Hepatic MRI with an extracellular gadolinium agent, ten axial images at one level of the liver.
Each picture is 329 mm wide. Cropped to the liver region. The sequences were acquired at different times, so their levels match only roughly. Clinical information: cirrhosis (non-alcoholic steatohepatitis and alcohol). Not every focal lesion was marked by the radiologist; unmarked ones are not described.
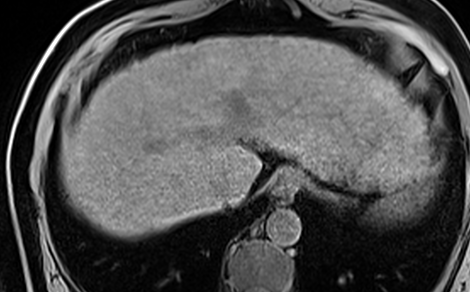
Image 1: Fat-suppressed T1 before contrast.
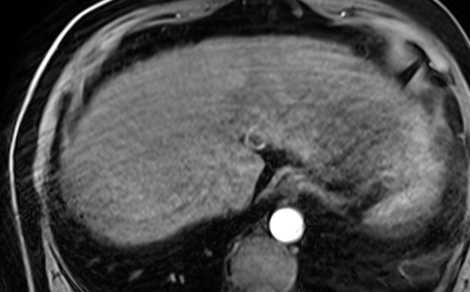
Image 2: First of three arterial acquisitions.
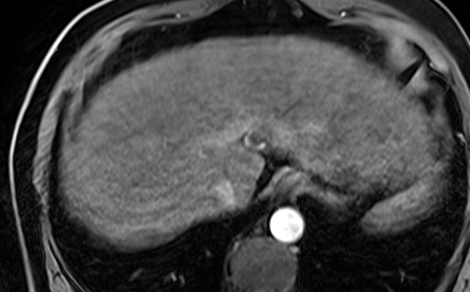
Image 3: Arterial phase, second of three in one breath-hold.
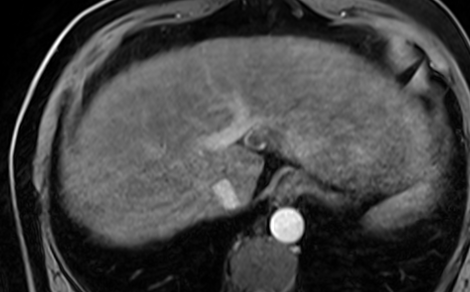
Image 4: Third of three arterial acquisitions.
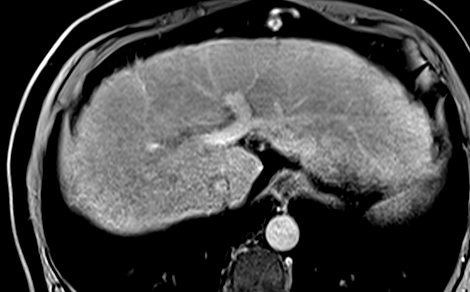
Image 5: Fat-suppressed T1, portal venous phase.
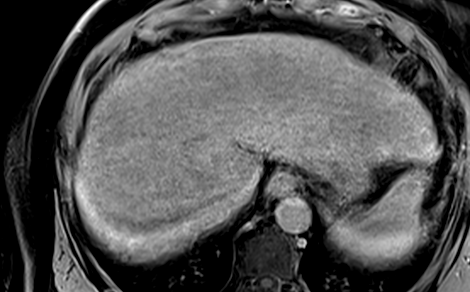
Image 6: T1 fat-sat after contrast, delayed phase.
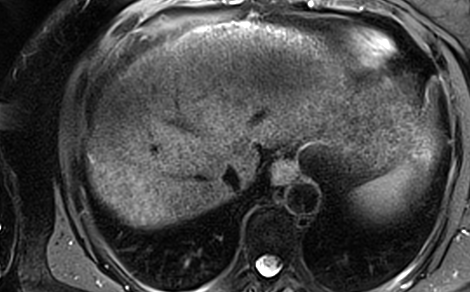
Image 7: T2 fat-sat.
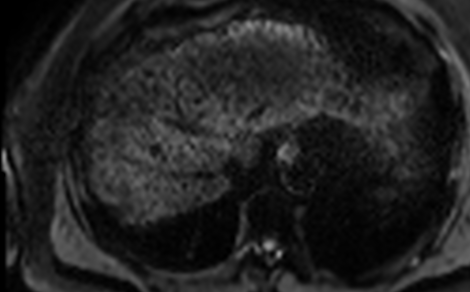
Image 8: DWI at low b-value (b = 40).
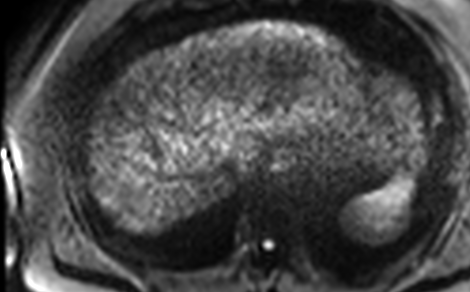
Image 9: Diffusion-weighted, high b-value (b = 800 s/mm²).
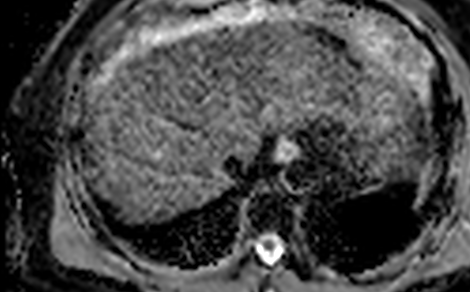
Image 10: ADC map.
This patient had no HCC.